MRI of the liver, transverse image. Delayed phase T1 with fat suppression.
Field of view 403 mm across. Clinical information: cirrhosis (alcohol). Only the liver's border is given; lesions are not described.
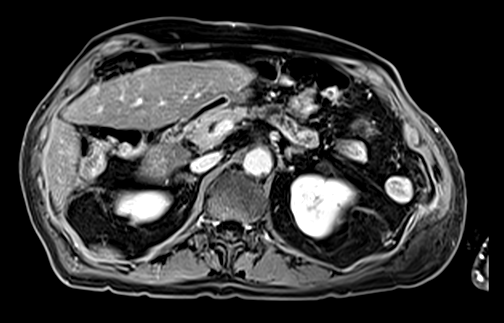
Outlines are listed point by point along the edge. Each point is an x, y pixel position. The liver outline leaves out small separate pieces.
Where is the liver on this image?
The outline of the liver runs through (169, 63) (238, 63) (241, 66) (253, 68) (254, 75) (249, 78) (249, 81) (242, 88) (234, 91) (222, 100) (205, 105) (198, 110) (189, 113) (177, 123) (164, 126) (162, 128) (93, 128) (91, 126) (79, 124) (76, 127) (75, 174) (73, 176) (72, 185) (67, 194) (65, 209) (60, 213) (50, 209) (47, 204) (47, 143) (57, 124) (57, 119) (66, 113) (66, 108) (74, 100) (78, 100) (85, 94) (104, 85) (110, 85) (120, 81) (139, 69) (167, 65). A separate part of the liver in this plane: (156, 141) (161, 143) (180, 143) (185, 148) (187, 156) (184, 161) (167, 168) (159, 176) (146, 177) (140, 171) (141, 160) (145, 148).